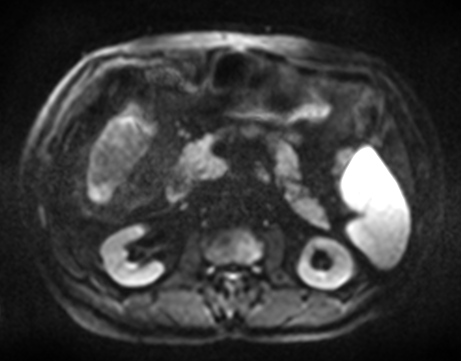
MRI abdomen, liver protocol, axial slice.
DWI at high b-value (b = 800 s/mm²).
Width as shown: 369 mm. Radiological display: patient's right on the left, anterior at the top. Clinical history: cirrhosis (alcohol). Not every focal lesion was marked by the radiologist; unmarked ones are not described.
A 2.3 cm lesion in segment VI is seen. It is hyperintense on high b-value diffusion.
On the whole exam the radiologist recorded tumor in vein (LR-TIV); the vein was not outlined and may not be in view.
Recorded diagnosis: HCC.